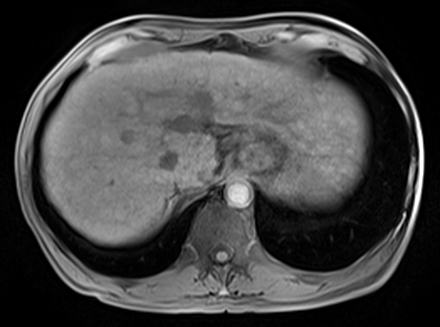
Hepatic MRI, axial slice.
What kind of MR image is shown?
Pre-contrast T1 with fat suppression.
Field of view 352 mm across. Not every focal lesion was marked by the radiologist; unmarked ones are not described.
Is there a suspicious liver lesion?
1.7 cm nodule in segment 1. It is about isointense to the liver on pre-contrast T1.
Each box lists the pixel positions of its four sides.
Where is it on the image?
Bounding box of the nodule: left=198, top=169, right=212, bottom=182.
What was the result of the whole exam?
On the whole exam it was read as LI-RADS LR-5. Diagnosed as hepatocellular carcinoma on imaging.